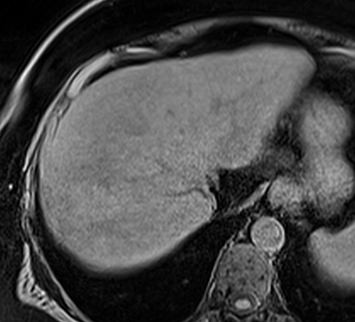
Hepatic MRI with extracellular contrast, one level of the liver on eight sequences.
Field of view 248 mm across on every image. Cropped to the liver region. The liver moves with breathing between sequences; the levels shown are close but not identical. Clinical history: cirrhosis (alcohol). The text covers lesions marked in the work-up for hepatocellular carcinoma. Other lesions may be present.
Image 1: Fat-suppressed T1 before contrast.
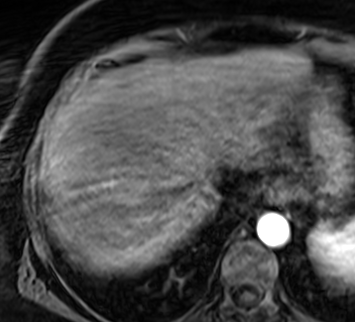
Image 2: Fat-suppressed T1, arterial phase.
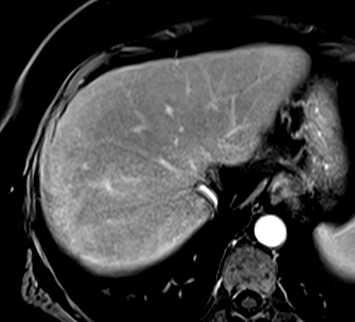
Image 3: Portal venous phase T1 with fat suppression.
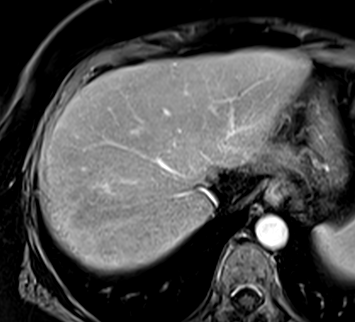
Image 4: Fat-suppressed T1, delayed phase.
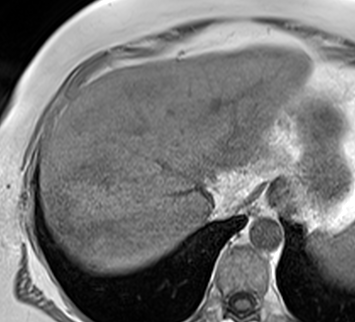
Image 5: T1 in-phase.
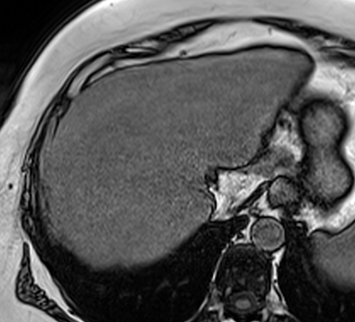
Image 6: T1 out-of-phase.
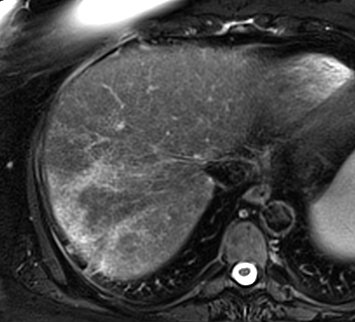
Image 7: Fat-suppressed T2.
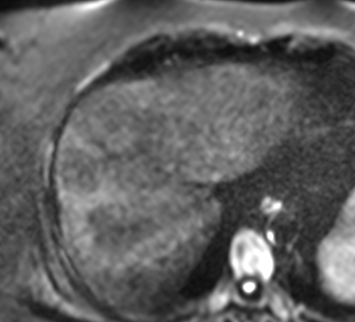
Image 8: DWI at high b-value (b = 800 s/mm²).
IMPRESSION: No hepatocellular carcinoma was diagnosed in this patient.